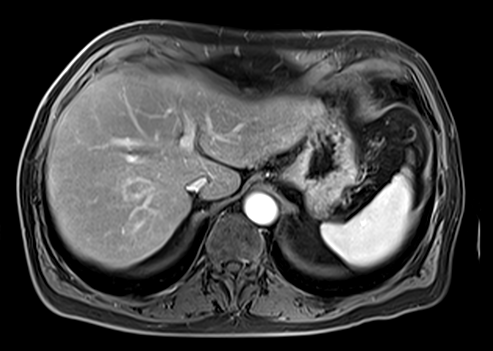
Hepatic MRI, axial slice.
T1 fat-sat after contrast, portal venous phase.
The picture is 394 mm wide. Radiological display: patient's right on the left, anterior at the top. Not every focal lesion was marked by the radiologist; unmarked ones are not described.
There is a 30 mm segment 7 lesion. It has nearly the same signal as the liver in the portal venous phase. It is cut away from its widest part here. An enhancing capsule in the portal venous phase was recorded for this lesion. Washout in the portal venous phase was recorded for this lesion and is subtle at most on this image. With all sequences, the radiologist's category is LI-RADS category LR-5 (definitely HCC). Biopsy showed poorly differentiated hepatocellular carcinoma.